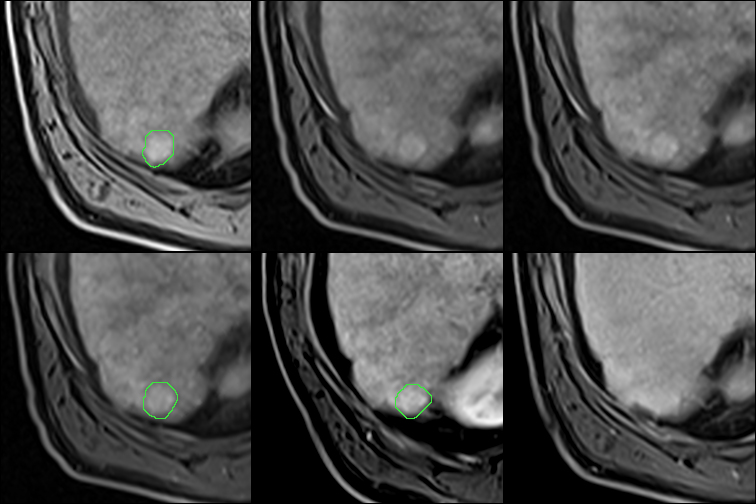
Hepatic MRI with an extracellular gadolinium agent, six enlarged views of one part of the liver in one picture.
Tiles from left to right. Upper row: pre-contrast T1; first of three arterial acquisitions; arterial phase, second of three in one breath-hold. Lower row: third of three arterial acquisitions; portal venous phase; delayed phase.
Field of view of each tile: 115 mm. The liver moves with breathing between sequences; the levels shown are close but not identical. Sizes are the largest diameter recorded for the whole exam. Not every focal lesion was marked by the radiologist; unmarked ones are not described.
FINDINGS: A 1.6 cm nodule in segment 7 is seen. It has high signal on pre-contrast T1. It is brighter than the liver in the arterial phase. It remains hyperintense to the liver in the portal venous phase without washout and has no enhancing capsule. It cannot be told from the liver in the delayed phase.
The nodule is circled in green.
Summary: Nodule of 1.6 cm in segment 7. LR-3, intermediate probability of malignancy. Recorded as a presumed dysplastic nodule; not diagnosed as HCC.